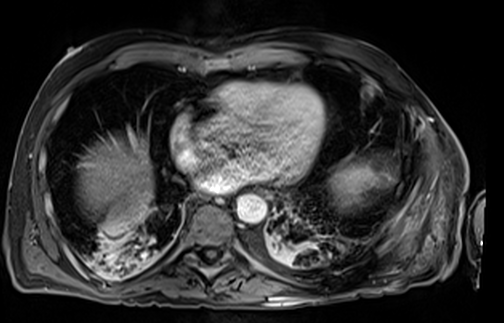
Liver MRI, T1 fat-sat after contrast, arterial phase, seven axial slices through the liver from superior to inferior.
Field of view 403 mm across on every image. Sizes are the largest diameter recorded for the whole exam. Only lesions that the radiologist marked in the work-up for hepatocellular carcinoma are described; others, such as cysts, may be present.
Image 1
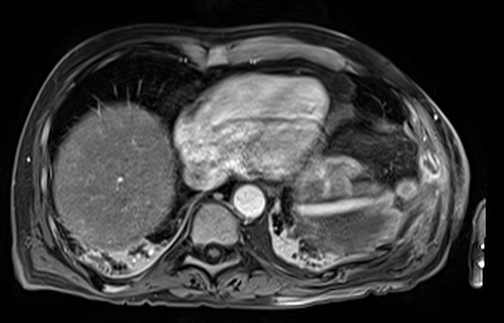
Image 2
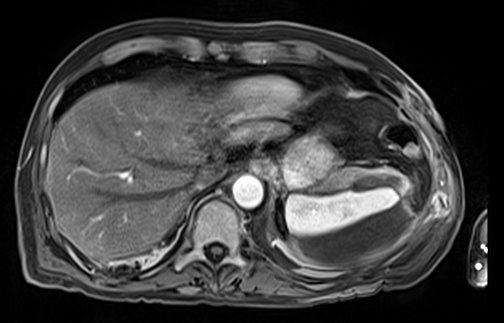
Image 3
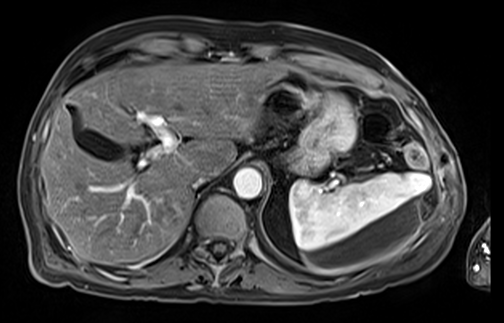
Image 4: A 35 mm mass in segment VII shows arterial phase hyperenhancement.
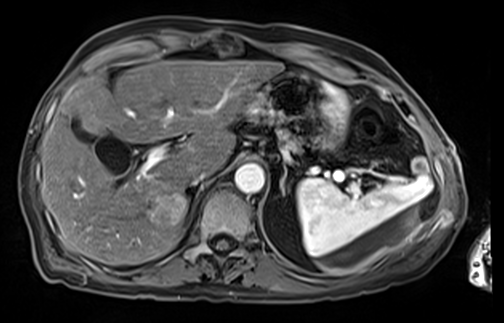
Image 5: The mass is seen again.
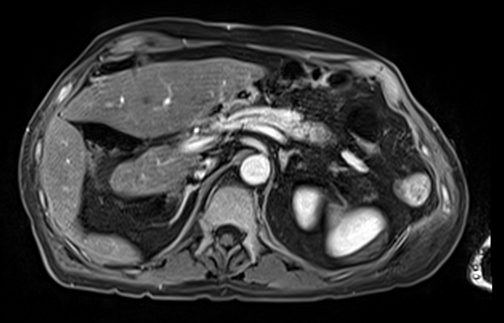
Image 6
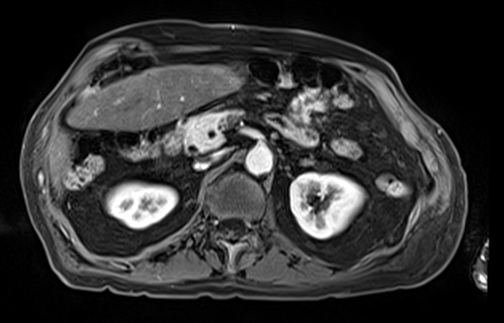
Image 7
Impression: Marked on the whole exam (one): mass of 35 mm in segment VII, LR-5, biopsy-proven HCC. Known cirrhosis. Background liver as recorded for the exam: moderate cirrhotic distortion.